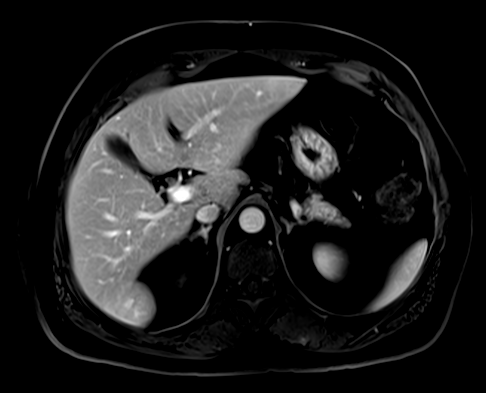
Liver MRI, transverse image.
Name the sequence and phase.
T1 fat-sat after contrast, delayed phase.
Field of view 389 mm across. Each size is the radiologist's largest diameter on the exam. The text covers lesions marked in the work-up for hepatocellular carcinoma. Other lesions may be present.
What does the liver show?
This image shows a 5.0 cm lesion in segments VI and VII. It shows no washout in the delayed phase. This slice passes off its center. The radiologist also recorded an enhancing capsule in the delayed phase.
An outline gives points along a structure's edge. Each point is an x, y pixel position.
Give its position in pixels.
The outline of the lesion runs through 126,285 140,285 147,288 150,292 153,298 156,312 151,322 148,324 132,324 130,322 124,321 118,314 118,294 121,288.
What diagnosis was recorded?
On the whole exam it was read as LI-RADS category LR-5 (definitely HCC). Diagnosed as hepatocellular carcinoma on imaging.